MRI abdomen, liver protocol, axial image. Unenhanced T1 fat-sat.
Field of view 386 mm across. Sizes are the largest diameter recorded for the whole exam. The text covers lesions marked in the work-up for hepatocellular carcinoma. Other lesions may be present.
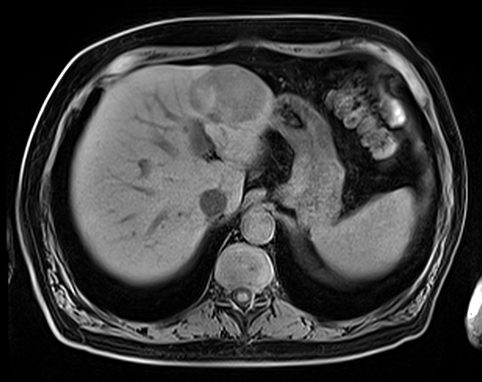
Findings: Lesion of 62 mm in segments II and III. It is darker than the liver on pre-contrast T1.
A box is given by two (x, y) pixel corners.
The lesion lies within (194, 64)-(268, 121).
Impression: Reading of the full exam: LI-RADS category LR-5 (definitely HCC). Diagnosed as hepatocellular carcinoma on imaging.